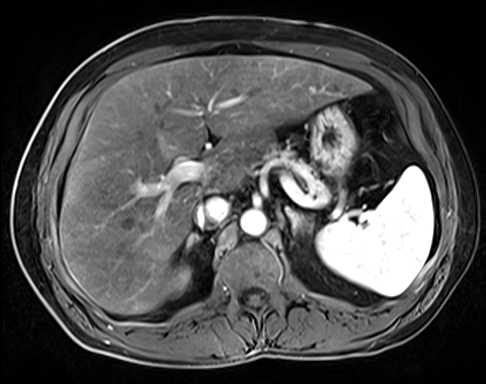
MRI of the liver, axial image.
Fat-suppressed T1, arterial phase.
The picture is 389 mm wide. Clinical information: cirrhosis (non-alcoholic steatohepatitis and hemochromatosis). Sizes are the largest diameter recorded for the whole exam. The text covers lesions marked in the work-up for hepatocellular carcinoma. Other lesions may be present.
Impression: No HCC was found on this exam.